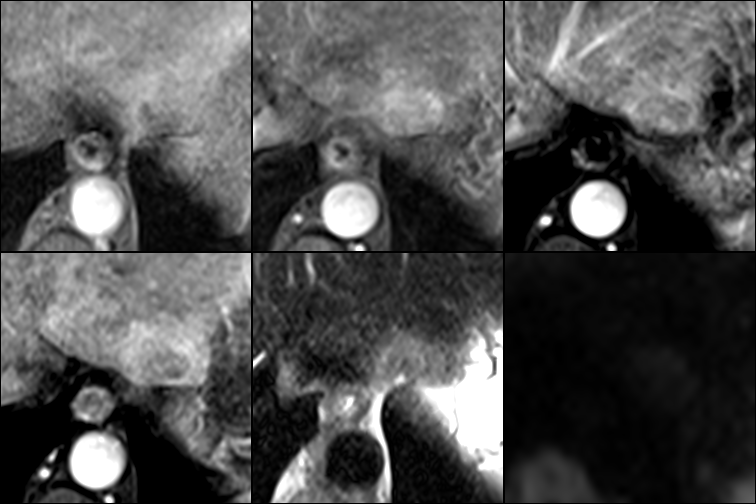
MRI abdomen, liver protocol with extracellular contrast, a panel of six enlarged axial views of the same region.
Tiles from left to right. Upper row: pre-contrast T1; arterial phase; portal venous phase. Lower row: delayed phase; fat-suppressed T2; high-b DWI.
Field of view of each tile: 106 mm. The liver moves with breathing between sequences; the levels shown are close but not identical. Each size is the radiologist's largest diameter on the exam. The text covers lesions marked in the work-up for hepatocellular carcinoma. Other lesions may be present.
Findings: This image shows a 28 mm segment 2 lesion. It shows arterial phase hyperenhancement. It washes out in the portal venous phase. It shows washout in the delayed phase and has an enhancing capsule. It has high signal on T2. It is markedly hyperintense on high b-value diffusion. It cannot be told from the liver on pre-contrast T1.
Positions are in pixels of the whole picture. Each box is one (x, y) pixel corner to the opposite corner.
On the portal venous phase tile, the lesion lies within (629, 95) to (694, 130).
Conclusion: Lesion of 28 mm in segment 2. LR-5 (definitely HCC). Diagnosed as hepatocellular carcinoma on imaging.